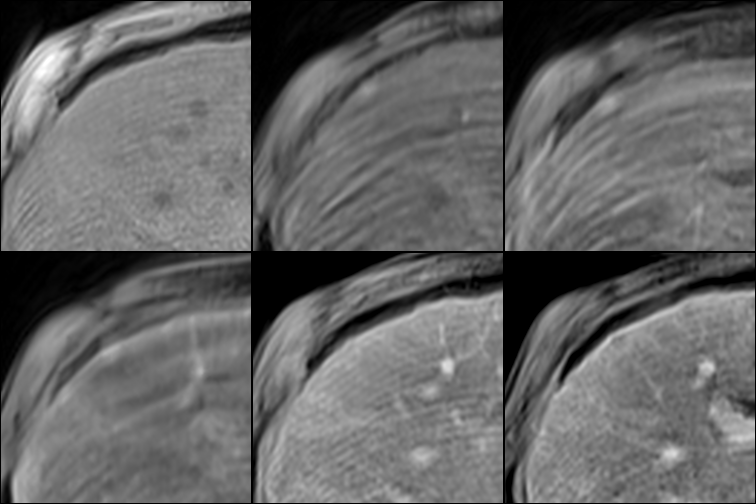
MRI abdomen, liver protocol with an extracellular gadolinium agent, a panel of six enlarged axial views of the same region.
Tiles from left to right. Upper row: pre-contrast T1; first of three arterial acquisitions; second of three arterial acquisitions. Lower row: third of three arterial acquisitions; portal venous phase; delayed phase.
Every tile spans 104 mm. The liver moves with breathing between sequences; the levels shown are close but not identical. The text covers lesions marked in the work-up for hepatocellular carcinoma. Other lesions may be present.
An 11 mm segment V nodule is seen. It shows arterial phase hyperenhancement. It is about isointense to the liver in the delayed phase and has an enhancing capsule. It has no correlate on pre-contrast T1 or in the portal venous phase. The radiologist also recorded washout in the delayed phase, which is at most subtle on these views. These views pass off its widest part.
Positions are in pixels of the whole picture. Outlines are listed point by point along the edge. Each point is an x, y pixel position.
Outline of the nodule on the first arterial phase tile: (364, 83) (375, 85) (375, 91) (372, 94) (361, 94) (361, 85). LI-RADS category LR-5 (definitely HCC). HCC by imaging criteria.